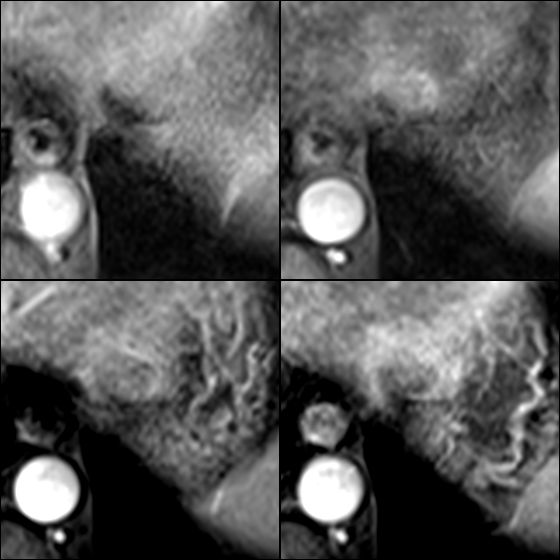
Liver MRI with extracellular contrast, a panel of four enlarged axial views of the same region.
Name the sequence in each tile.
Top row, left to right: pre-contrast T1; arterial phase. Bottom row: portal venous phase; delayed phase.
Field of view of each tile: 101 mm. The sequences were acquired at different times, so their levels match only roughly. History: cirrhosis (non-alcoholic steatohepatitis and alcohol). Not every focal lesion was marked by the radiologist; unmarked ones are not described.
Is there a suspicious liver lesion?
There is a lesion of 28 mm in segment 2. It shows arterial phase hyperenhancement. It is darker than the liver in the portal venous phase (washout). It washes out in the delayed phase and is bordered by an enhancing capsule. It is not visible on pre-contrast T1.
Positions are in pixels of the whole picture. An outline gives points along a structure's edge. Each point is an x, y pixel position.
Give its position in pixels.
Outline of the lesion on the portal venous phase tile: (108, 352) (131, 352) (142, 359) (149, 359) (157, 367) (157, 382) (146, 396) (115, 400) (93, 386) (89, 381) (89, 371).
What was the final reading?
Lesion of 28 mm in segment 2. LI-RADS LR-5. Diagnosed as hepatocellular carcinoma on imaging.